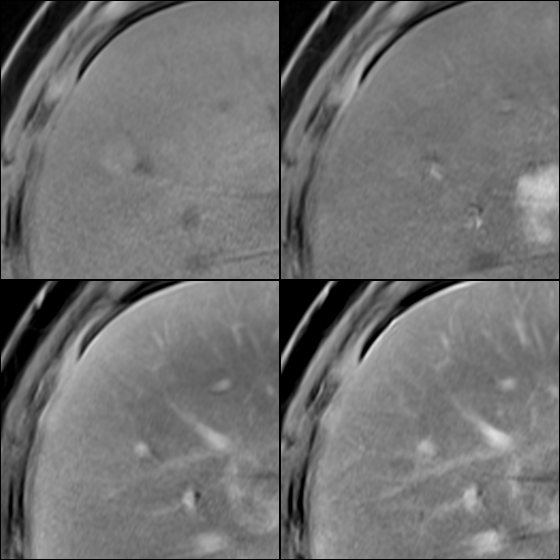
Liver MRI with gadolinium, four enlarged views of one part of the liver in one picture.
Tiles from left to right. Upper row: pre-contrast T1; arterial phase. Lower row: portal venous phase; delayed phase.
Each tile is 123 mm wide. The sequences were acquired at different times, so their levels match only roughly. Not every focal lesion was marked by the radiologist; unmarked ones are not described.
- Findings: There is a 22 mm segment VIII lesion. It is slightly brighter than the liver on pre-contrast T1. It has no correlate in the arterial phase, in the portal venous phase or in the delayed phase.
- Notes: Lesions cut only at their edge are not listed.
- Impression: Lesion of 22 mm in segment VIII. LR-3, intermediate probability of malignancy. Biopsy showed a dysplastic nodule.